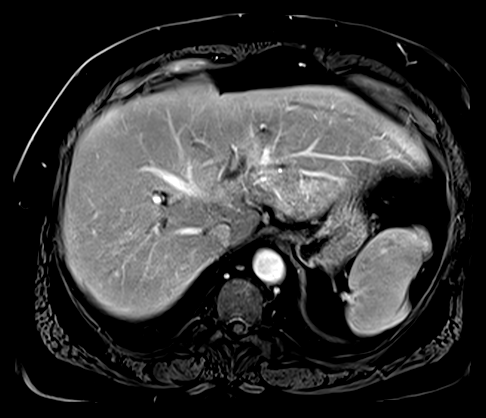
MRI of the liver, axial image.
Fat-suppressed T1, portal venous phase.
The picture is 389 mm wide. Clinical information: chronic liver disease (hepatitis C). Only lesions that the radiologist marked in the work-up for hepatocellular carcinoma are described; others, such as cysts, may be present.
This patient had no HCC.
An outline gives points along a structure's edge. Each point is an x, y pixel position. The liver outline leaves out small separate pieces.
Liver outline: 196,83 208,83 214,95 218,98 229,93 245,90 272,90 298,86 328,87 361,101 382,118 402,130 422,150 429,166 422,172 384,171 368,186 362,189 349,190 337,196 325,208 314,214 295,216 267,205 253,204 251,206 257,212 257,220 243,236 234,242 233,226 224,221 217,221 205,231 205,235 212,236 223,248 220,255 190,277 174,303 151,315 123,315 92,300 75,280 66,259 65,222 68,217 71,182 78,150 86,133 106,115 132,102 152,98 184,84.